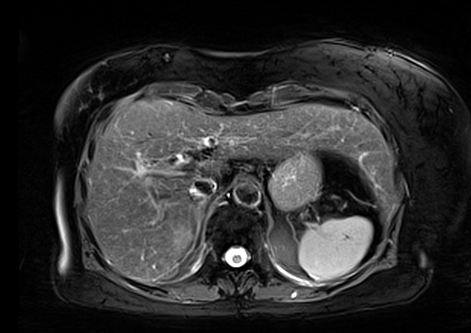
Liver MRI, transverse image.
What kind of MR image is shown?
T2 fat-sat.
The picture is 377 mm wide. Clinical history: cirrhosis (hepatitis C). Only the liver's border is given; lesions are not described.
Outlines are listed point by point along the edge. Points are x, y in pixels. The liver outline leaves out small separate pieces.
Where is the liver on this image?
The outline of the liver runs through (142, 102) (167, 102) (179, 105) (205, 119) (233, 119) (242, 116) (267, 115) (295, 110) (310, 104) (329, 105) (354, 112) (379, 130) (392, 159) (392, 194) (387, 212) (383, 218) (376, 191) (367, 173) (362, 165) (347, 152) (326, 147) (303, 147) (276, 156) (217, 156) (220, 137) (218, 135) (207, 135) (201, 138) (200, 146) (194, 149) (181, 150) (168, 156) (136, 159) (134, 161) (136, 174) (141, 177) (189, 179) (189, 194) (195, 203) (195, 215) (192, 237) (186, 249) (169, 267) (158, 275) (150, 277) (141, 277) (126, 272) (120, 269) (108, 255) (94, 225) (89, 210) (89, 181) (94, 156) (105, 131) (122, 113).